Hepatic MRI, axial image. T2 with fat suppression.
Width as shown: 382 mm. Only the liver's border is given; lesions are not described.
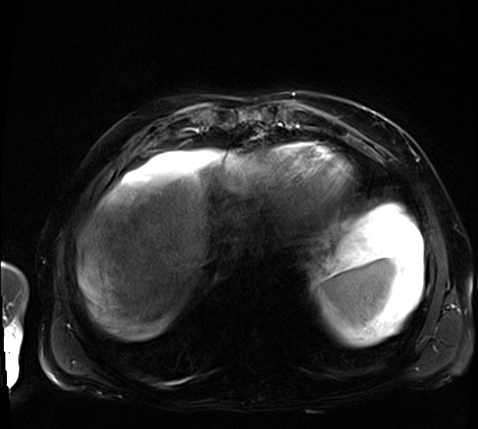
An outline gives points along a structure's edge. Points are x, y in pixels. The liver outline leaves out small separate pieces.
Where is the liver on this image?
The outline of the liver runs through 198,175 204,175 217,181 222,191 206,218 205,231 203,233 203,256 197,261 194,267 195,271 192,280 167,307 146,315 134,313 124,308 115,291 112,282 112,275 110,273 115,244 123,225 143,203 158,195 171,183 179,180 187,180.